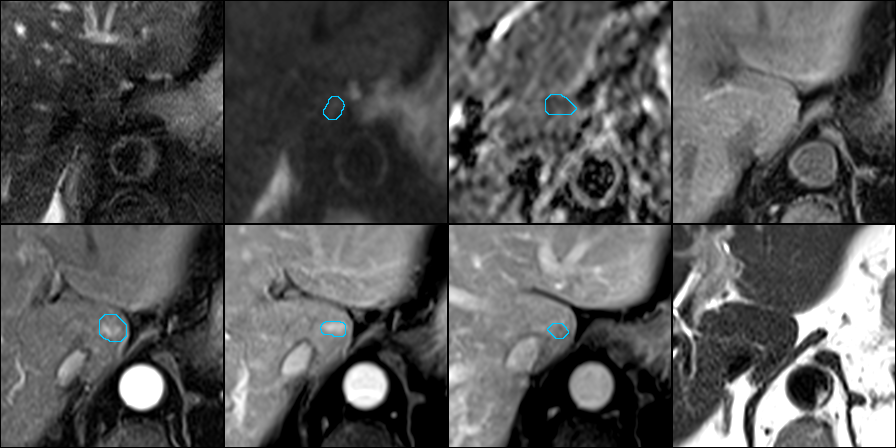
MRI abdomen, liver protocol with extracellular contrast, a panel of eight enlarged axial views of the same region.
Top row, left to right: fat-suppressed T2; high-b DWI; ADC map; pre-contrast T1. Bottom row: arterial phase; portal venous phase; delayed phase; T2 HASTE.
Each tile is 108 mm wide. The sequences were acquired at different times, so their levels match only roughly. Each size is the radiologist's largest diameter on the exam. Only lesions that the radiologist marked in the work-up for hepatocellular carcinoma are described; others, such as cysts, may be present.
Reading: A 1.4 cm segment I lesion is seen. It has high signal on high b-value diffusion. It has a lower ADC than the liver. It enhances more than the liver in the arterial phase. It remains hyperintense to the liver in the portal venous phase without washout and shows no capsule. It is about isointense to the liver in the delayed phase. It cannot be told from the liver on T2 or on pre-contrast T1. These views pass off its widest part.
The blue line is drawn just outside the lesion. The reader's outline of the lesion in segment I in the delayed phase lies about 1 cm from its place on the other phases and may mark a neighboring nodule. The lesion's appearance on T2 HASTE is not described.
Summary: 1.4 cm lesion in segment I. Major LI-RADS features recorded: arterial phase hyperenhancement and washout. LR-5, definitely HCC. Diagnosed as hepatocellular carcinoma on imaging.